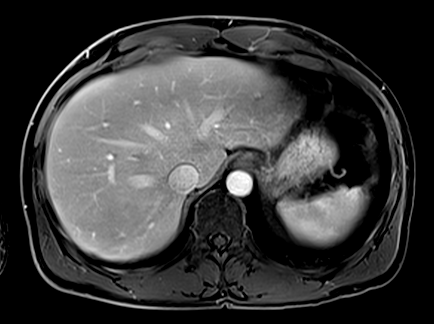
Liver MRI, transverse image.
Portal venous phase T1 with fat suppression.
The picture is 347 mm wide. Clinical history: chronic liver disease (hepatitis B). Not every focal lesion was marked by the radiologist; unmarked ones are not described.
IMPRESSION: This patient had no HCC.
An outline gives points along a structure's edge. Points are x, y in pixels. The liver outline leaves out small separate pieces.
The liver's border passes through (207, 57) (226, 57) (229, 59) (237, 59) (243, 62) (252, 63) (258, 66) (279, 80) (303, 104) (303, 111) (293, 119) (278, 136) (265, 144) (242, 144) (235, 145) (233, 147) (225, 145) (223, 148) (226, 155) (215, 166) (209, 177) (202, 184) (198, 183) (199, 175) (197, 169) (190, 162) (184, 160) (175, 165) (166, 174) (165, 185) (169, 191) (180, 195) (182, 198) (172, 233) (168, 239) (157, 248) (135, 257) (126, 258) (100, 257) (87, 251) (59, 218) (47, 178) (47, 163) (50, 157) (51, 143) (60, 117) (65, 111) (68, 103) (87, 87) (111, 75) (123, 74) (125, 72) (132, 71) (142, 71) (144, 69) (155, 68) (170, 62) (184, 62) (186, 60) (198, 60).